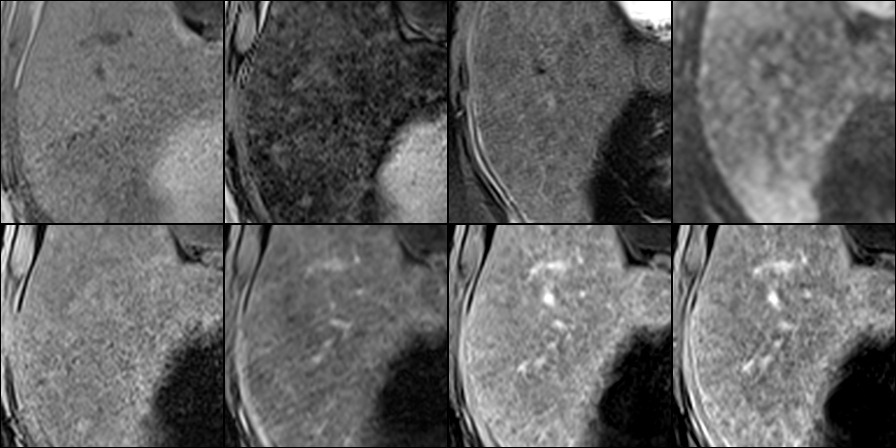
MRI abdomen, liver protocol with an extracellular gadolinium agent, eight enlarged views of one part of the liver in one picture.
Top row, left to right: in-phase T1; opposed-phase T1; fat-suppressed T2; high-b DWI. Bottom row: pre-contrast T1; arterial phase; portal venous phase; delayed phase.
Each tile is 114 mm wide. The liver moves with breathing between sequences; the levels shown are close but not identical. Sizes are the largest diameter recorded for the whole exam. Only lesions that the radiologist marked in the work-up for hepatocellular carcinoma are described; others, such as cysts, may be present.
Impression: No HCC was found on this exam. Known cirrhosis.